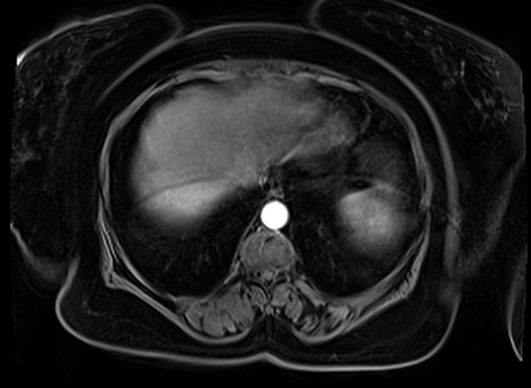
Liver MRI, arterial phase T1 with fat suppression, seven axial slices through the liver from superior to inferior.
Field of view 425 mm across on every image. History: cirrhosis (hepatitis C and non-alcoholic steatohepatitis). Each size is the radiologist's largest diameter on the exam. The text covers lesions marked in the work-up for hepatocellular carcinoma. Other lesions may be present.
Image 1
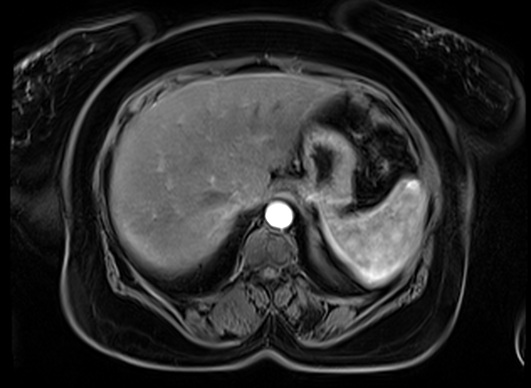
Image 2
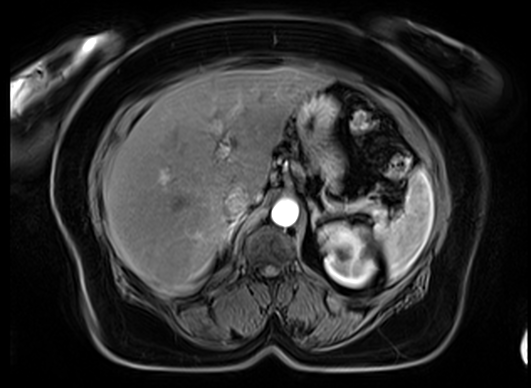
Image 3
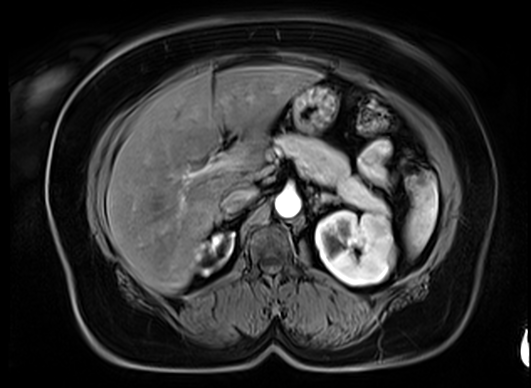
Image 4: A 30 mm lesion in segment 7 shows arterial phase hyperenhancement.
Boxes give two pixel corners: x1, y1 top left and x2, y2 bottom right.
The lesion in segment 7 lies within x1=188 y1=200 x2=212 y2=239.
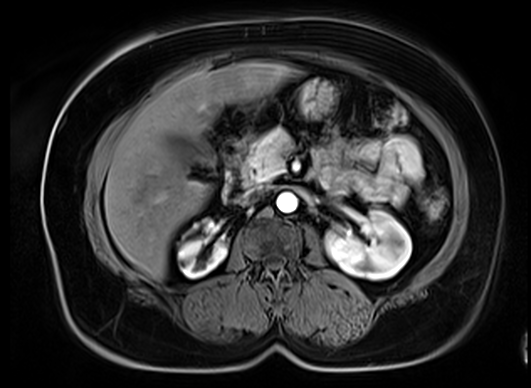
Image 5
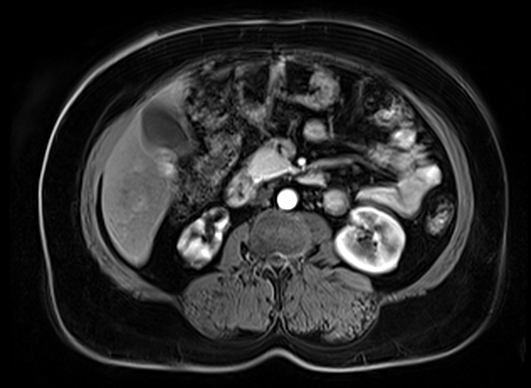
Image 6: An 18 mm segment 5 lesion shows arterial phase hyperenhancement. Bounding box of the lesion in segment 5: x1=158 y1=163 x2=174 y2=177.
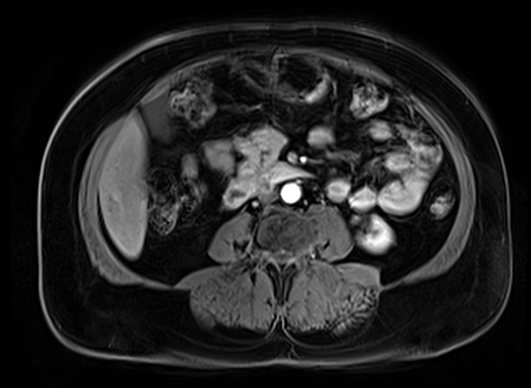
Image 7
Conclusion: Marked on the whole exam (two): 30 mm segment 7 lesion, LR-5, biopsy-proven HCC; 18 mm lesion in segment 5, LR-5, HCC by imaging. Multiple tumors, early stage by the Barcelona criteria. Background liver as recorded for the exam: no cirrhotic distortion.